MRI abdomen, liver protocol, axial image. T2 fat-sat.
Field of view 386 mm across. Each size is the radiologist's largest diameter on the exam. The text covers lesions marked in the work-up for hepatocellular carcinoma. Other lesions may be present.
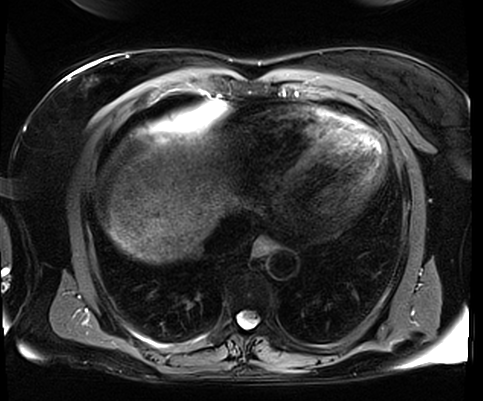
No HCC was found on this exam. Background: cirrhosis.